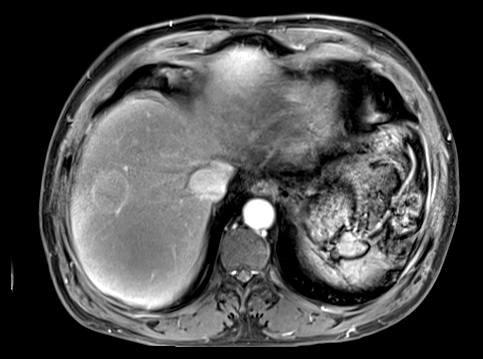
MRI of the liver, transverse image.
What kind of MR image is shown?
Fat-suppressed T1, portal venous phase.
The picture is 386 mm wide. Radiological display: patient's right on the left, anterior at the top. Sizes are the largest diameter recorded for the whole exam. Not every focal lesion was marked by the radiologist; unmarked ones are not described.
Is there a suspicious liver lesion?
Lesion of 37 mm in segment VIII. It is about isointense to the liver in the portal venous phase and has an enhancing capsule. The radiologist also recorded washout in the portal venous phase, which is at most subtle on this image.
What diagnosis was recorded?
Reading of the full exam: LI-RADS category LR-5 (definitely HCC). Biopsy: moderately differentiated hepatocellular carcinoma.